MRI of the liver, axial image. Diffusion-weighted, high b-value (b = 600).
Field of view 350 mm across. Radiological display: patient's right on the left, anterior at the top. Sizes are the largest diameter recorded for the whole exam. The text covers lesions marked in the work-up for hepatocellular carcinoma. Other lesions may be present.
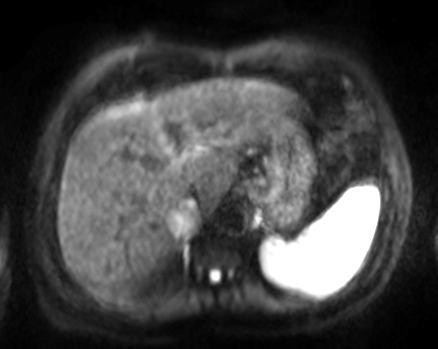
FINDINGS: There is a 32 mm lesion in segment VII. It has high signal on high b-value diffusion.
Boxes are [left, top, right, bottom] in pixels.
Position of the lesion: [167, 199, 201, 240].